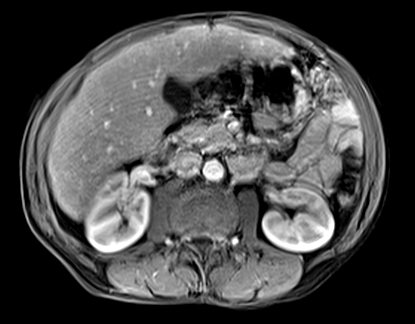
MRI abdomen, liver protocol, axial image.
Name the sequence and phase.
Fat-suppressed T1, portal venous phase.
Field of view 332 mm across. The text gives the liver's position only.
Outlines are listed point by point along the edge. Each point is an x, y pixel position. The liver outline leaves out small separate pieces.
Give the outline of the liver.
The liver's border passes through (197, 28) (204, 28) (208, 31) (213, 31) (218, 28) (233, 29) (244, 34) (266, 38) (273, 41) (281, 48) (270, 55) (263, 55) (261, 53) (229, 53) (221, 58) (208, 71) (200, 74) (189, 82) (180, 79) (174, 73) (168, 71) (160, 83) (160, 96) (164, 103) (171, 108) (172, 117) (141, 151) (133, 156) (126, 157) (101, 175) (89, 194) (88, 201) (83, 209) (82, 215) (80, 217) (76, 217) (65, 209) (55, 192) (50, 179) (50, 162) (52, 160) (53, 147) (55, 145) (59, 127) (81, 92) (86, 87) (90, 77) (98, 69) (125, 56) (127, 53) (141, 45) (160, 38) (178, 34) (187, 29).